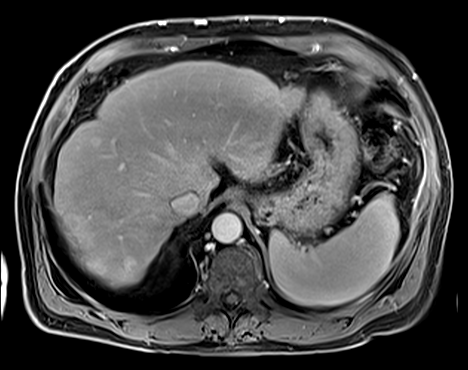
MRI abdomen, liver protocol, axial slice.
Fat-suppressed T1, portal venous phase.
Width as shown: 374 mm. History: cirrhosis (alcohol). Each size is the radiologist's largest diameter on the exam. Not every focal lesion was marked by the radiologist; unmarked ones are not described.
A 12 mm lesion in segment VIII is seen. It does not wash out in the portal venous phase and shows no capsule. 15 mm lesion in segment VII. It stays brighter than the liver in the portal venous phase (no washout) and shows no capsule.
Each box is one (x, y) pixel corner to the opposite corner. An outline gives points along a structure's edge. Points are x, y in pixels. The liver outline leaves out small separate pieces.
Bounding box of the lesion in segment VIII: (92, 137) to (101, 145). The lesion in segment VII lies within (124, 256) to (137, 271). Whole exam. The lesion in segment VIII: LR-2, hemangioma. The lesion in segment VII: LR-2, hemangioma.
Liver outline: 196,63 215,63 244,69 268,81 279,93 295,87 300,89 300,100 282,126 273,151 273,159 263,175 258,178 241,177 233,172 224,160 212,158 208,169 214,174 215,181 208,189 202,206 200,207 201,198 197,190 187,190 172,196 166,204 176,218 172,222 169,233 159,243 150,258 147,259 141,274 135,281 127,285 108,285 107,282 84,267 75,255 72,234 56,203 59,163 63,150 71,137 82,127 96,123 100,119 99,109 124,87 150,75.